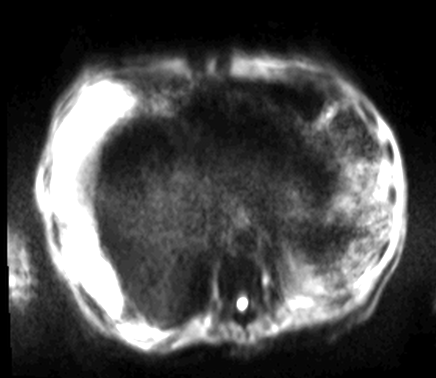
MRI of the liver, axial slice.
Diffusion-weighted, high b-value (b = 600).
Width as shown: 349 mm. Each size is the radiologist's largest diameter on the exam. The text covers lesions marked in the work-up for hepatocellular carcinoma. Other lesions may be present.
{"impression": "No hepatocellular carcinoma was diagnosed in this patient. The liver is cirrhotic."}